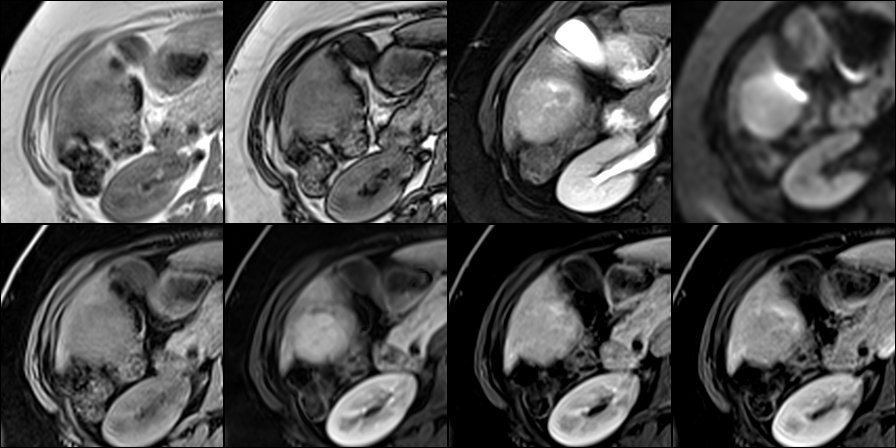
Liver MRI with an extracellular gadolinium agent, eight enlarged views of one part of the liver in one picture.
Top row, left to right: in-phase T1; opposed-phase T1; fat-suppressed T2; high-b DWI. Bottom row: pre-contrast T1; arterial phase; portal venous phase; delayed phase.
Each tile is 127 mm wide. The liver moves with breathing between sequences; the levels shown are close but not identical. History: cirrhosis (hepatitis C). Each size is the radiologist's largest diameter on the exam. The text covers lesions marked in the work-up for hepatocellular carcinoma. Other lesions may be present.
- Findings: A 47 mm lesion in segment V is seen. It is slightly brighter than the liver on T2. It is markedly hyperintense on high b-value diffusion. It is darker than the liver on pre-contrast T1. It is hyperenhancing in the arterial phase. It has nearly the same signal as the liver in the portal venous phase. It has nearly the same signal as the liver in the delayed phase and has an enhancing capsule. The radiologist also recorded washout, which is at most subtle on these views.
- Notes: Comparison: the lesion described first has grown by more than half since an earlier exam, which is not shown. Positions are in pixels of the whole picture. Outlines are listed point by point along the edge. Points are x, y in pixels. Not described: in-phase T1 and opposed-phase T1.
- Position: On the pre-contrast T1 tile, the outline of the lesion runs through 112,303 131,317 131,333 129,337 120,346 102,356 78,356 74,354 67,345 67,333 72,320 89,307 110,305.
- Impression: 47 mm segment V lesion. Major LI-RADS features recorded: arterial phase hyperenhancement, washout, an enhancing capsule and threshold growth. Further features on the exam: mosaic architecture. LR-5, definitely HCC. Biopsy showed well differentiated hepatocellular carcinoma.